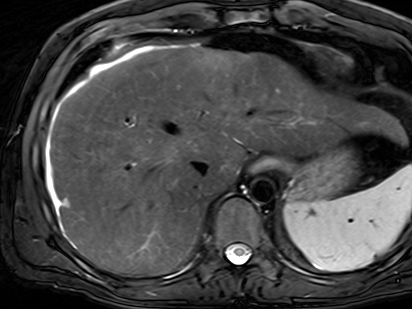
Liver MRI with gadolinium, seven matched axial images.
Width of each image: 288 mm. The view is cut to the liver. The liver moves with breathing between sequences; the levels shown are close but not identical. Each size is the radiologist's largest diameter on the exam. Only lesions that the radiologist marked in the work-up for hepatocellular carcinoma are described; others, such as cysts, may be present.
Image 1: T2 fat-sat.
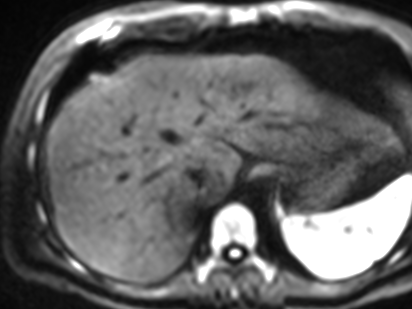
Image 2: DWI at high b-value, b800.
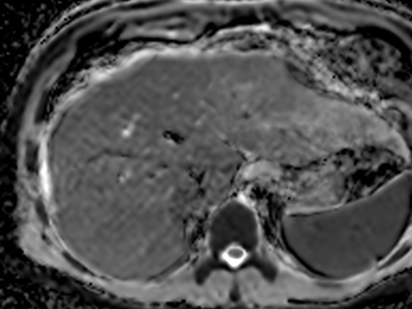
Image 3: Apparent diffusion coefficient map.
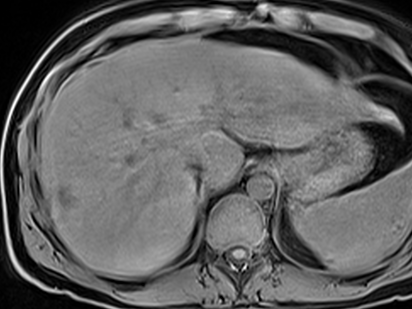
Image 4: Pre-contrast T1 with fat suppression.
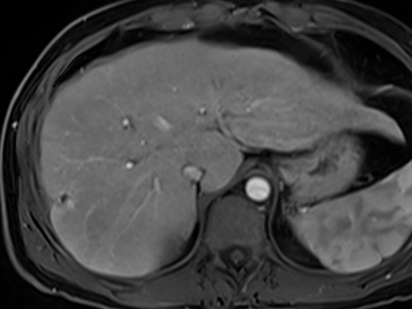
Image 5: Fat-suppressed T1, early after contrast.
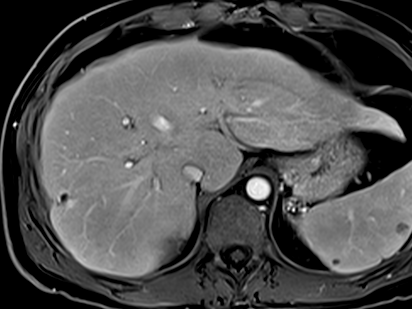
Image 6: T1 fat-sat after contrast, portal venous phase.
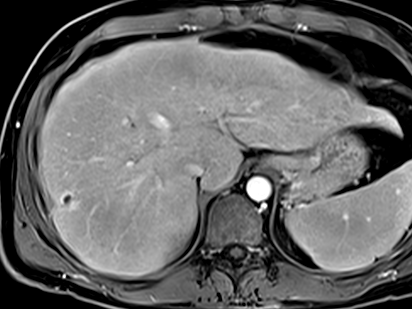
Image 7: T1 fat-sat after contrast, delayed phase.
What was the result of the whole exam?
No hepatocellular carcinoma was diagnosed in this patient. Background: cirrhosis.